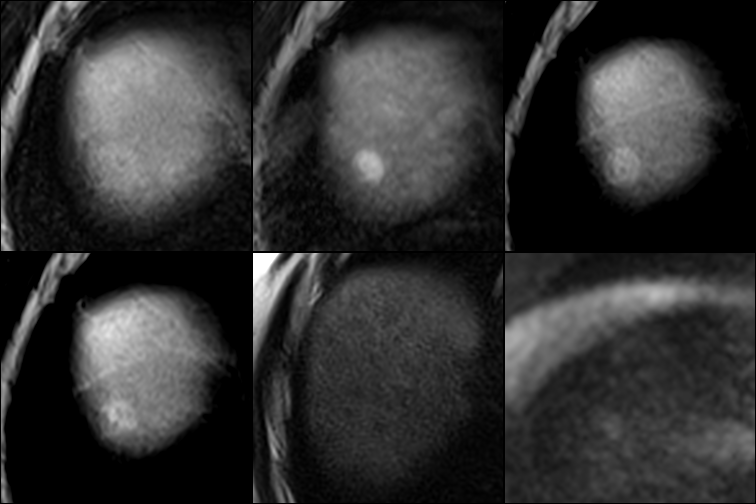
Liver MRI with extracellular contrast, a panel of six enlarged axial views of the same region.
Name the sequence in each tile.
Tiles from left to right. Upper row: pre-contrast T1; arterial phase; portal venous phase. Lower row: delayed phase; fat-suppressed T2; high-b DWI.
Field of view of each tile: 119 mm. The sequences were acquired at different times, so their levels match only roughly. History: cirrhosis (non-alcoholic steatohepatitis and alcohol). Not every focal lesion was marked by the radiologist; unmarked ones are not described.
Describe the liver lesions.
This image shows a 19 mm segment 8 nodule. It enhances more than the liver in the arterial phase. It is brighter than the liver in the portal venous phase and has no enhancing capsule. It is brighter than the liver in the delayed phase. It has no correlate on pre-contrast T1, on T2 or on high b-value diffusion. The radiologist also recorded washout, which is hard to see on these views.
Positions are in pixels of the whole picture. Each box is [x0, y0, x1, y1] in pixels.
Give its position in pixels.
On the arterial phase tile, the nodule lies within [354, 152, 382, 182].
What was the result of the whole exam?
Nodule of 19 mm in segment 8. Major features: arterial phase hyperenhancement and washout. LR-4, probably HCC. The major features alone would give LR-5; the radiologist chose one step lower. The radiologist's working diagnosis was a dysplastic nodule.